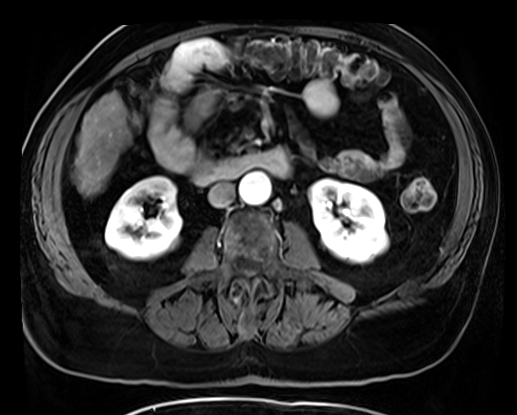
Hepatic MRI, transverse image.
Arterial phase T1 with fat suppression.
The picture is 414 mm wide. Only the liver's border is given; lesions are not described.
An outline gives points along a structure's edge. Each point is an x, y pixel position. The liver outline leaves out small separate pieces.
The outline of the liver runs through 115,92 125,108 125,120 130,131 130,139 127,145 116,157 113,168 100,192 95,195 88,195 78,188 75,181 76,157 79,149 81,131 87,118 98,107 98,105.